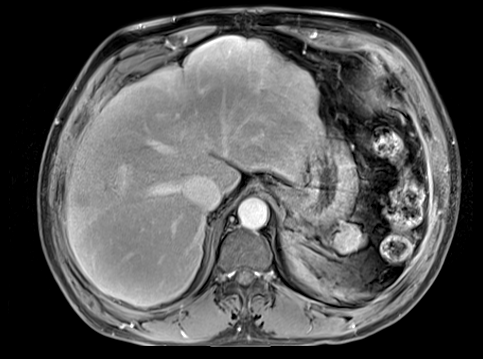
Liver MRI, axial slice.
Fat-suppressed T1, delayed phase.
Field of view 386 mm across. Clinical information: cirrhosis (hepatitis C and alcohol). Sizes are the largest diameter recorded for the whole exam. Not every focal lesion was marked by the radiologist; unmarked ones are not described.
{"findings": "2.1 cm segment 8 lesion. It washes out in the delayed phase. An enhancing capsule in the delayed phase was recorded for this lesion. This image shows a 3.7 cm lesion in segment 8. It shows subtle washout in the delayed phase. It is cut away from its widest part here. An enhancing capsule in the delayed phase was recorded for this lesion.",
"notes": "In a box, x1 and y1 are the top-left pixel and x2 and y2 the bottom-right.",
"position": "The 21 mm lesion in segment 8 lies within x1=71 y1=191 x2=88 y2=207. Position of the 37 mm lesion in segment 8: x1=99 y1=174 x2=119 y2=198.", "impression": "Whole exam. The 21 mm lesion in segment 8: LR-5, HCC by imaging. The 37 mm lesion in segment 8: LR-5, biopsy-proven HCC."}